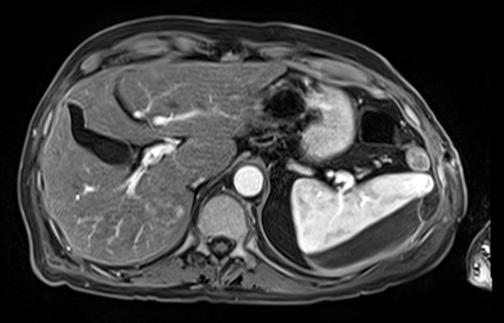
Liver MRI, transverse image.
T1 fat-sat after contrast, arterial phase.
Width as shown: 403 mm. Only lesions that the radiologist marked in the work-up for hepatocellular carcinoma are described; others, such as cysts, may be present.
{"findings": "There is a lesion of 35 mm in segment 7. It enhances more than the liver in the arterial phase.",
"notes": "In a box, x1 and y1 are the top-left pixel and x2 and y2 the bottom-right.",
"position": "Bounding box of the lesion: x1=148 y1=193 x2=185 y2=227.", "impression": "On the whole exam it was read as LR-5 (definitely HCC). Biopsy showed well differentiated hepatocellular carcinoma."}